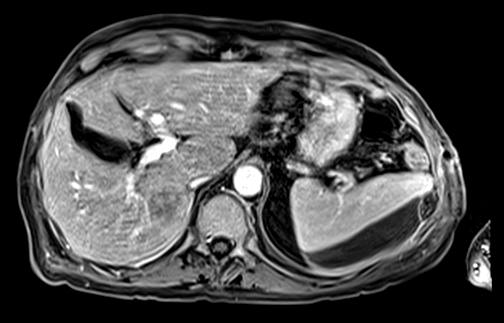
MRI abdomen, liver protocol, transverse image.
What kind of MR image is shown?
T1 fat-sat after contrast, portal venous phase.
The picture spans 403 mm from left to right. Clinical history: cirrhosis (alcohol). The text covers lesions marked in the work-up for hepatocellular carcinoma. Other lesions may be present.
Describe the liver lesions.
This image shows an observation of 3.5 cm in segment 7. It is darker than the liver in the portal venous phase (washout). An enhancing capsule in the portal venous phase was recorded for this lesion.
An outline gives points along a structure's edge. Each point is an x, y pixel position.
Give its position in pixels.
Outline of the observation: 159,190 172,191 182,199 184,203 185,216 184,220 180,224 158,224 151,219 151,217 146,212 146,201.